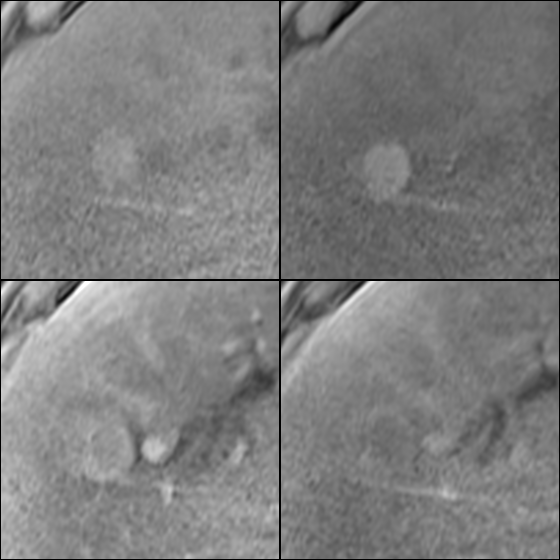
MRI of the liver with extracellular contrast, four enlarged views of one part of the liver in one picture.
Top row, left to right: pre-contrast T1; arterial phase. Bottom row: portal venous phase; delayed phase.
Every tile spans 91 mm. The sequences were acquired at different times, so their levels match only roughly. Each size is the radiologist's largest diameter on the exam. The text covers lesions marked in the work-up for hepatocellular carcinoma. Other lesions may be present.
An observation in segment 8 is seen. It has nearly the same signal as the liver on pre-contrast T1. It shows arterial phase hyperenhancement. It has nearly the same signal as the liver in the portal venous phase. It shows subtle washout in the delayed phase. An enhancing capsule was recorded for this lesion. Major LI-RADS features recorded: arterial phase hyperenhancement, washout and an enhancing capsule. LR-5 (definitely HCC). Diagnosed as hepatocellular carcinoma on imaging.